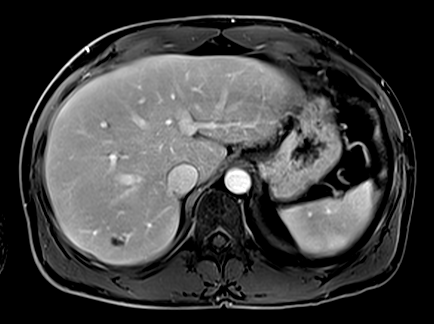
Liver MRI, axial image.
Portal venous phase T1 with fat suppression.
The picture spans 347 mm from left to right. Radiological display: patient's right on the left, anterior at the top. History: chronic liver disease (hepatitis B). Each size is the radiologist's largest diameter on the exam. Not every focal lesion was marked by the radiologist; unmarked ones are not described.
IMPRESSION: No HCC was found on this exam.
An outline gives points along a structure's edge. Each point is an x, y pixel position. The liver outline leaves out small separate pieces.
The outline of the liver runs through (156, 57) (236, 59) (261, 63) (272, 68) (280, 75) (291, 81) (291, 93) (279, 108) (275, 122) (269, 134) (263, 139) (231, 141) (228, 139) (212, 138) (198, 128) (190, 136) (194, 139) (209, 140) (214, 145) (219, 146) (223, 150) (221, 159) (204, 179) (201, 178) (200, 167) (192, 160) (178, 160) (174, 163) (165, 175) (165, 190) (175, 200) (175, 220) (171, 234) (156, 252) (148, 254) (139, 260) (111, 260) (109, 258) (102, 257) (92, 248) (75, 240) (59, 214) (59, 209) (56, 205) (50, 181) (50, 153) (53, 135) (63, 111) (83, 90) (108, 75) (126, 71) (146, 60) (154, 59).